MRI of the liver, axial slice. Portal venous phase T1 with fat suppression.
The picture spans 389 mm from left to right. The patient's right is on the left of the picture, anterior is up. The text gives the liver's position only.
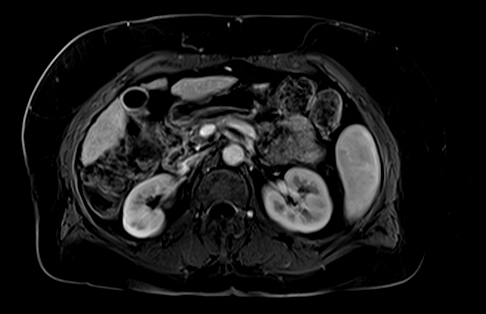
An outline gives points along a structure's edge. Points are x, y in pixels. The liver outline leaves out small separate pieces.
The liver's border passes through (117, 101) (119, 101) (122, 107) (122, 113) (125, 119) (120, 132) (112, 143) (106, 146) (90, 162) (87, 162) (84, 160) (84, 147) (90, 132). A separate part of the liver in this plane: (213, 77) (226, 77) (232, 78) (233, 80) (226, 86) (215, 91) (210, 91) (206, 94) (188, 95) (173, 92) (172, 89) (184, 78) (197, 78) (200, 80) (202, 78). Another part of it: (158, 80) (165, 80) (165, 86) (163, 88) (150, 88) (147, 86) (147, 84).